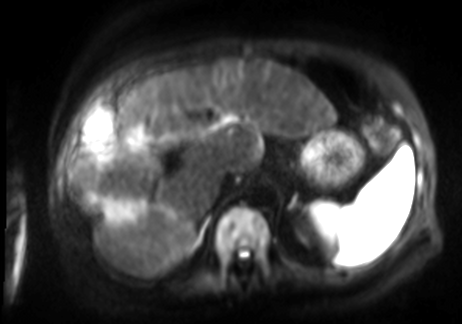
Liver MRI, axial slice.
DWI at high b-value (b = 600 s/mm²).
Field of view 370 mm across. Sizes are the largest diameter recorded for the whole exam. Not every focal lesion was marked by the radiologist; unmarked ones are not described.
- Impression: No HCC was found on this exam. Background: cirrhosis.